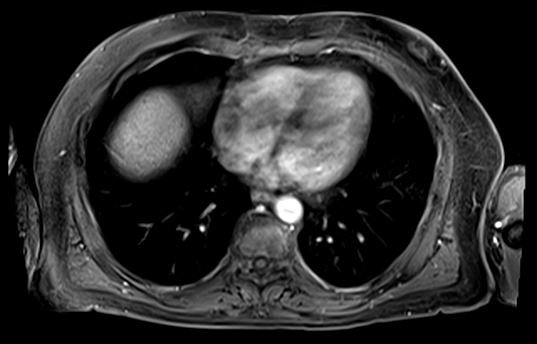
MRI of the liver, fat-suppressed T1, portal venous phase, seven axial slices through the liver from superior to inferior.
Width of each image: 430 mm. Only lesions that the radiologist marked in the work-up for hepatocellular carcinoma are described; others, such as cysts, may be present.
Image 1
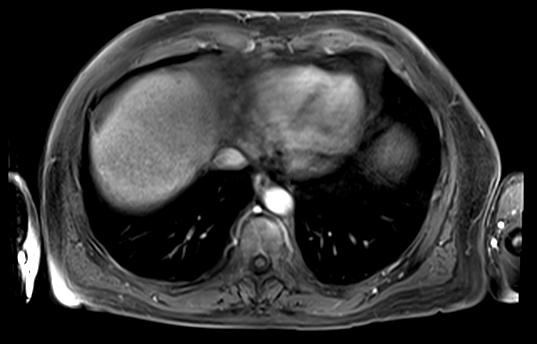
Image 2
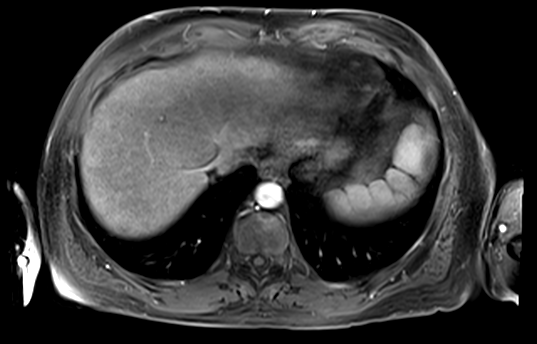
Image 3
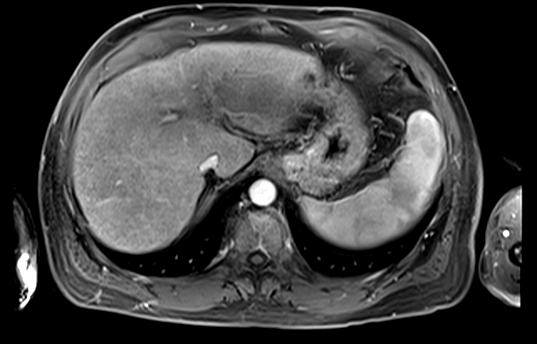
Image 4
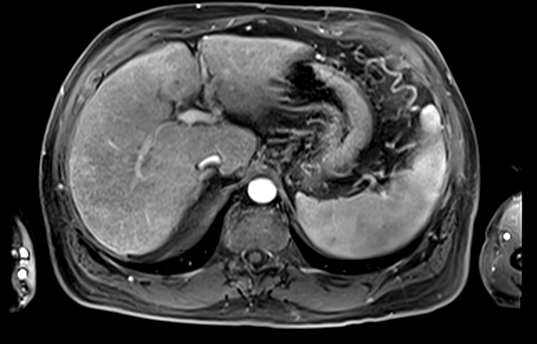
Image 5
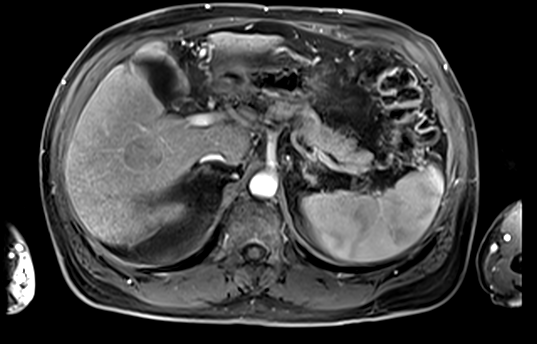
Image 6: A 3.4 cm segment 5 observation is darker than the liver in the portal venous phase (washout).
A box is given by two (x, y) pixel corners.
The observation lies within (124, 134)-(162, 172).
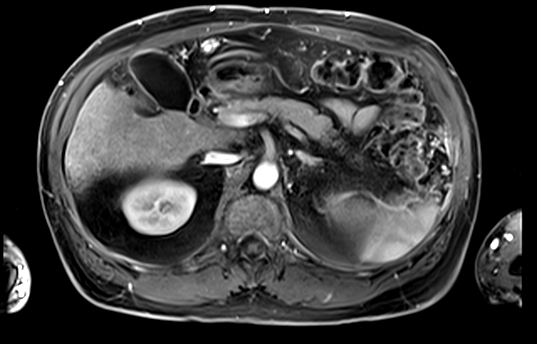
Image 7
Impression: One lesion marked on this exam: 3.4 cm observation in segment 5, LR-5, biopsy-proven HCC. Single tumor, early stage by the Barcelona criteria. The liver is cirrhotic. Background liver as recorded for the exam: moderate cirrhotic distortion.